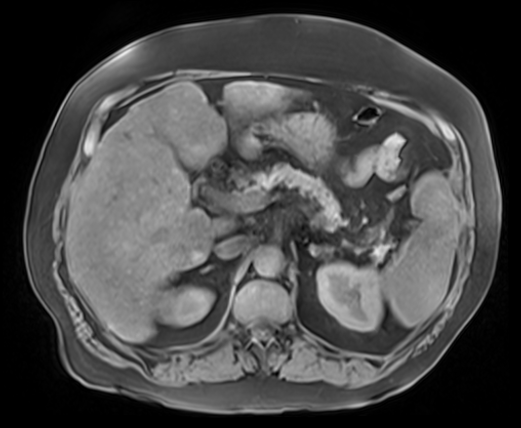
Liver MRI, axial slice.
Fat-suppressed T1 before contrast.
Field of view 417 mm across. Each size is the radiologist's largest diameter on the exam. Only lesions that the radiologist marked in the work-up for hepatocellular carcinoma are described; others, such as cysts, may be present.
- Findings: A 25 mm lesion in segment 3 is seen. It is visible on pre-contrast T1. It is cut away from its widest part here.
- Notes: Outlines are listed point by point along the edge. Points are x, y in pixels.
- Position: Outline of the lesion: (244, 136) (253, 138) (258, 146) (258, 151) (253, 157) (246, 157) (238, 149) (237, 142).